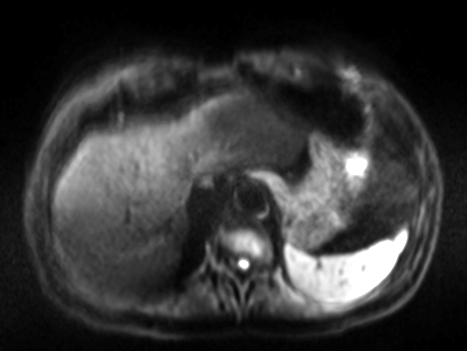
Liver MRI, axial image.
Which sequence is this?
DWI at high b-value, b600.
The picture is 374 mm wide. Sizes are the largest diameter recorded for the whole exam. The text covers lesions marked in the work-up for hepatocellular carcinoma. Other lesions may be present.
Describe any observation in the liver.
This patient had no HCC. Background: cirrhosis.